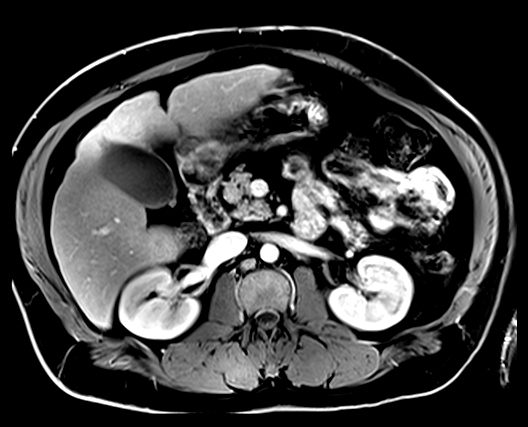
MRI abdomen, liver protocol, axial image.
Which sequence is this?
Fat-suppressed T1, portal venous phase.
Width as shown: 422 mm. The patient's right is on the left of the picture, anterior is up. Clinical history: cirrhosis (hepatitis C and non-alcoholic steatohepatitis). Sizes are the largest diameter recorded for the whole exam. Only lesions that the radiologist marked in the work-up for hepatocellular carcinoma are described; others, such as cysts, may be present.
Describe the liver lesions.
No hepatocellular carcinoma was diagnosed in this patient.